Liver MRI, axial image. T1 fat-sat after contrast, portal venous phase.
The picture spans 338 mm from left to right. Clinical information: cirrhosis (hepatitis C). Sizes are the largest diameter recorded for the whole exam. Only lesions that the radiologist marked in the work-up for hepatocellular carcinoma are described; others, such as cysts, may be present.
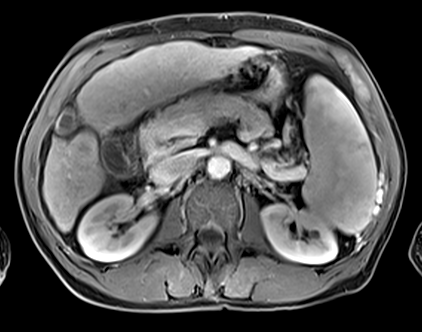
- Findings: Lesion of 2.9 cm in segment 5. It is partly darker than the liver in the portal venous phase (subtle washout) and has an enhancing capsule.
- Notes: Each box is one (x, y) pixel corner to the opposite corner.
- Position: Position of the lesion: (68, 133) to (95, 165).